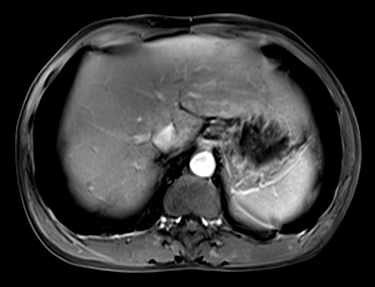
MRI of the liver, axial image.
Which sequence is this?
Portal venous phase T1 with fat suppression.
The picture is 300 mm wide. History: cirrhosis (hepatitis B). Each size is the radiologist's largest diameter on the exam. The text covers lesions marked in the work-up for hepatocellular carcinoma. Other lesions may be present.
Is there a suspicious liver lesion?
A 10 mm segment 7 nodule is seen. It is about isointense to the liver in the portal venous phase and shows no capsule. The radiologist also recorded washout in the portal venous phase, which is at most subtle on this image.
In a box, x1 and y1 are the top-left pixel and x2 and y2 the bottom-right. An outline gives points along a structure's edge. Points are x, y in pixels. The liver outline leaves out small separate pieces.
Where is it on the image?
Bounding box of the nodule: x1=86 y1=181 x2=95 y2=191.
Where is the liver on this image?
Liver outline: 148,37 214,37 220,40 254,47 260,50 264,56 270,56 279,60 287,71 312,96 315,104 315,117 307,134 294,145 292,144 286,130 266,113 251,113 246,110 233,116 211,116 198,140 188,150 180,153 166,153 164,155 163,157 166,161 166,166 162,181 150,199 139,211 135,214 129,215 123,220 103,220 81,209 68,196 59,179 58,136 62,95 75,67 90,52 128,50.